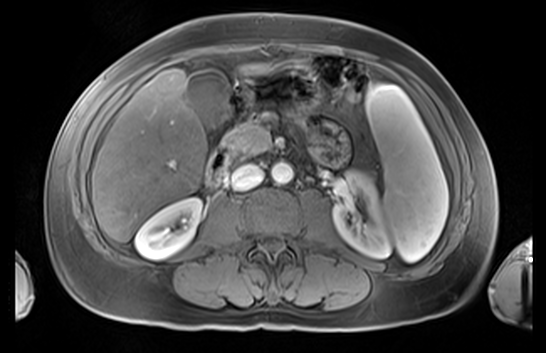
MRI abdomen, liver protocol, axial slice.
Arterial phase T1 with fat suppression.
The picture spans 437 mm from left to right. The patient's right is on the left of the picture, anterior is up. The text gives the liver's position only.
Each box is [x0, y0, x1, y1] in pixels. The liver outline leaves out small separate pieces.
The liver lies within [94, 67, 204, 243].